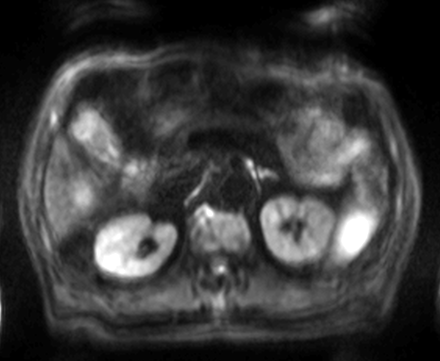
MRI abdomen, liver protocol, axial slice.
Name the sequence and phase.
DWI at high b-value (b = 600).
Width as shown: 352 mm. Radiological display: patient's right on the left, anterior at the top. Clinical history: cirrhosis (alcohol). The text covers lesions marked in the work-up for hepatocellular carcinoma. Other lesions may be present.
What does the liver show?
30 mm segment 5 mass. It has high signal on high b-value diffusion. This slice passes off its center.
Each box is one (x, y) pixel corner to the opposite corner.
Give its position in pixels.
Position of the mass: (74, 187) to (93, 207).